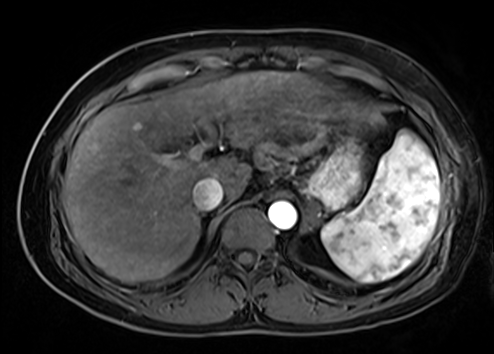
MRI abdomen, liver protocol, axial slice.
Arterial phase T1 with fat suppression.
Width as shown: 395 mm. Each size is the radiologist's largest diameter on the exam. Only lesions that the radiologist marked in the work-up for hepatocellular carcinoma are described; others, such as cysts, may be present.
Description: There is a 9 mm observation in segment VIII. It is hyperenhancing in the arterial phase.
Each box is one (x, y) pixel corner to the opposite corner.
Bounding box of the observation: (133, 122) to (141, 130).